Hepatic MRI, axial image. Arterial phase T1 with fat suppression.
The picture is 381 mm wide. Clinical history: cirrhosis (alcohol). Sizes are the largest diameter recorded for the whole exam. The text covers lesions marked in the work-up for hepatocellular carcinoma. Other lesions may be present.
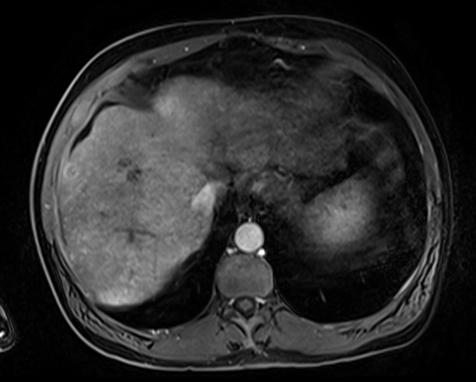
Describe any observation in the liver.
There is a 15 mm observation in segment 8. It is brighter than the liver in the arterial phase.
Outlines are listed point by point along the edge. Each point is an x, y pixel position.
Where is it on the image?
Outline of the observation: (72, 163) (74, 163) (76, 166) (77, 174) (74, 178) (67, 178) (64, 176) (63, 171) (67, 165).
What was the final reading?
On the whole exam it was read as LR-5, definitely HCC. Diagnosed as hepatocellular carcinoma on imaging.